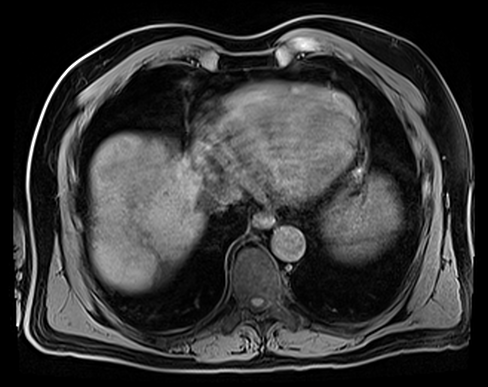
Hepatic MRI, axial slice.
Pre-contrast T1 with fat suppression.
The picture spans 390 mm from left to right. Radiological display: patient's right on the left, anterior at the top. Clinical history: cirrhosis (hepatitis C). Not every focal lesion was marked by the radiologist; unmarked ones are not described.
There is a 7.0 cm mass in segment 8. It is darker than the liver on pre-contrast T1.
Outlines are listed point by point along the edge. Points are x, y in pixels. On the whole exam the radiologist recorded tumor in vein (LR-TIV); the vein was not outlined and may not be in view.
The outline of the mass runs through (123, 141) (133, 145) (148, 142) (159, 154) (162, 186) (156, 198) (147, 205) (128, 204) (120, 197) (117, 187) (99, 175) (98, 163) (101, 157) (111, 147). Recorded as hepatocellular carcinoma.